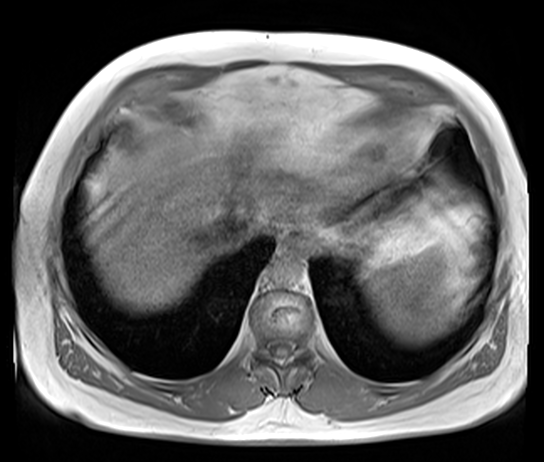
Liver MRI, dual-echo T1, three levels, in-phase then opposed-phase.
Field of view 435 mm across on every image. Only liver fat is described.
Image 1 of 6: In-phase T1.
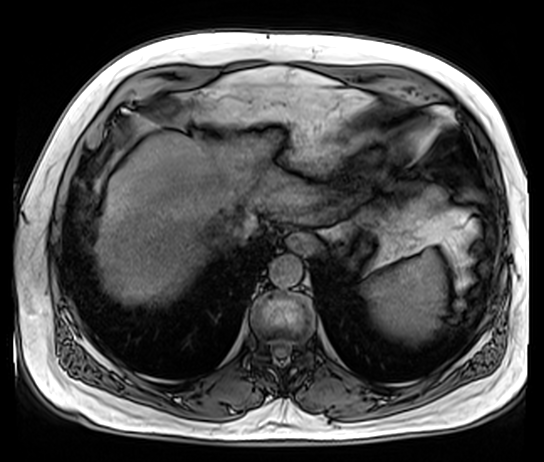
Image 2 of 6: Opposed-phase T1.
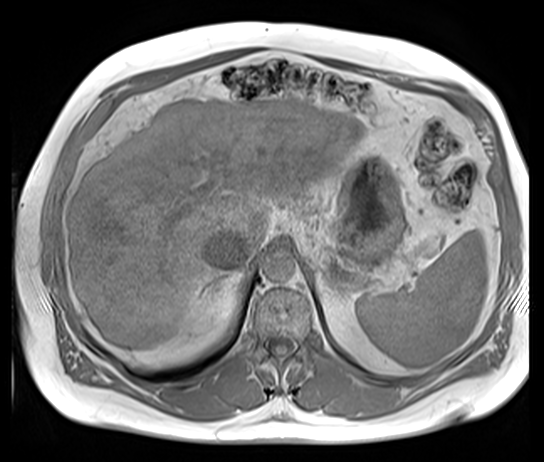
Image 3 of 6: T1 in-phase.
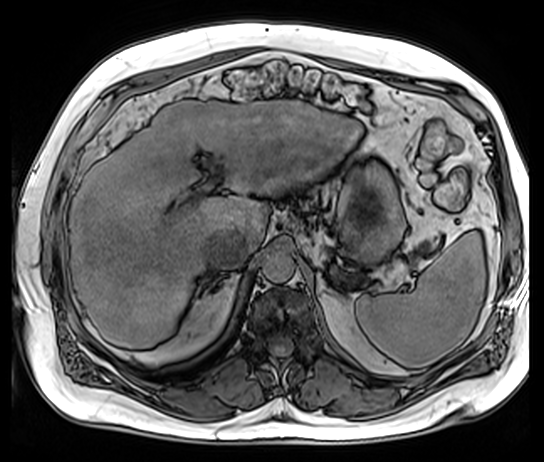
Image 4 of 6: T1 out-of-phase.
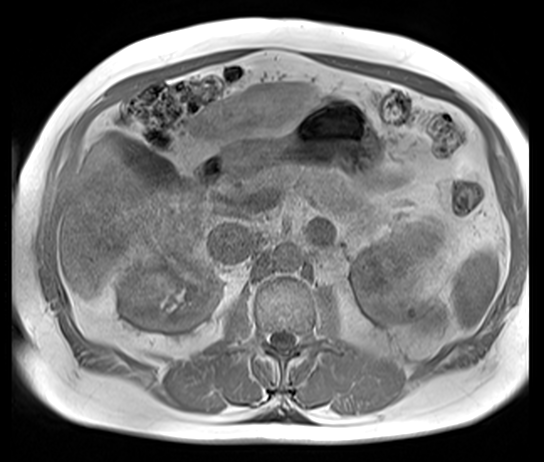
Image 5 of 6: T1 in-phase.
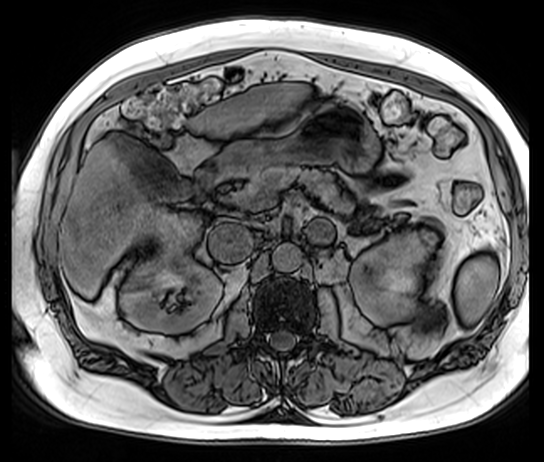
Image 6 of 6: Opposed-phase T1.
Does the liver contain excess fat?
Steatosis, grade 1 on a scale of 0 to 3. Liver signal drops slightly from in-phase to opposed-phase.